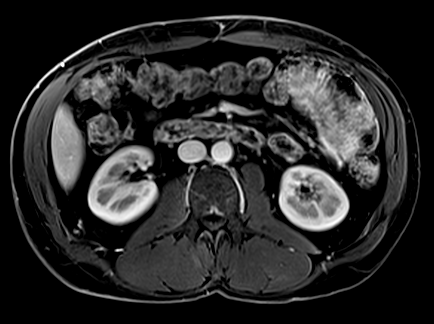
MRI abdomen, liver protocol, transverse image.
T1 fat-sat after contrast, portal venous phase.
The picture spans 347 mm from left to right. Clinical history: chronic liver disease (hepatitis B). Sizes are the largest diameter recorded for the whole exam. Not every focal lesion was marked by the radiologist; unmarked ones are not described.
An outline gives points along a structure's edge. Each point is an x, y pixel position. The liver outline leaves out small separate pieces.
Liver outline: 60,107 68,112 79,137 79,161 77,163 77,172 74,180 69,185 66,185 60,179 53,153 54,118 56,111.